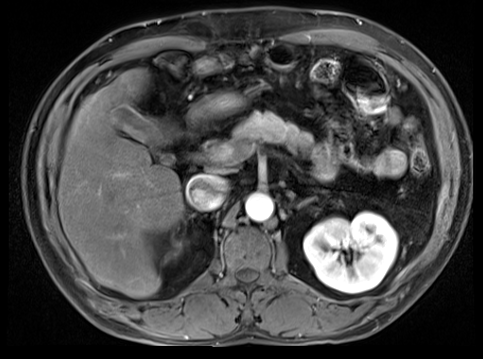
Hepatic MRI, transverse image.
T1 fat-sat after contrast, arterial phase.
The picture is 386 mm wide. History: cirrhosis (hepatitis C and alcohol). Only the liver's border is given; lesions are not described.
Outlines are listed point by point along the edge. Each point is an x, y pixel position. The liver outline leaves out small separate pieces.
Liver outline: 138,72 143,74 143,81 133,92 121,100 120,105 113,107 107,112 106,123 113,129 113,136 118,141 138,150 145,156 146,165 148,167 165,169 173,175 180,199 180,212 178,216 169,224 148,235 147,247 155,280 155,288 145,294 128,292 112,285 95,274 90,268 80,246 74,240 67,228 63,216 61,199 61,187 66,159 71,146 72,136 82,116 85,104 94,96 104,93 116,86 126,77.